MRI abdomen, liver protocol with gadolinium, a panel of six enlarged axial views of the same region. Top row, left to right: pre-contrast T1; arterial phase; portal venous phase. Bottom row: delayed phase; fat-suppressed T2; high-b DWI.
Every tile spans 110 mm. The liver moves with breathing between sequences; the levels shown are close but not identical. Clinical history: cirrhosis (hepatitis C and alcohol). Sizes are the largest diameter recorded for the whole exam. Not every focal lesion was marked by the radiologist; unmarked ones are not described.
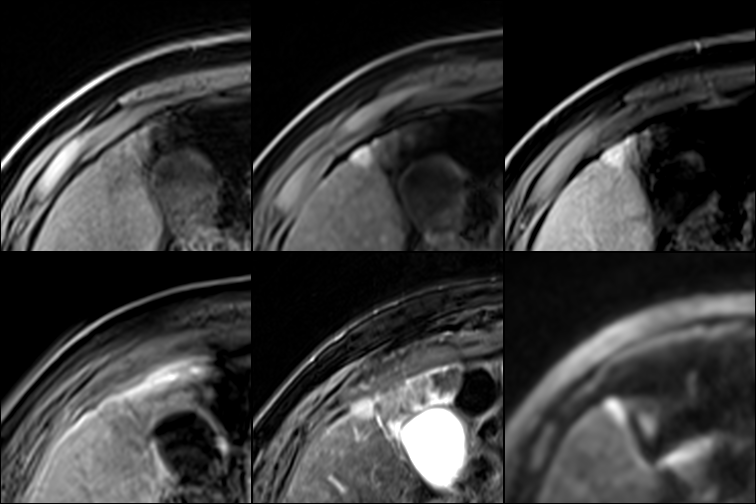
{"findings": "A nodule of 1.2 cm in segment 5 is seen. It is hyperenhancing in the arterial phase. It is brighter than the liver in the portal venous phase and shows no capsule. It is about isointense to the liver in the delayed phase. It is hyperintense on T2. It is brighter than the liver on high b-value diffusion. It cannot be told from the liver on pre-contrast T1. Washout in the portal venous phase was recorded for this lesion but is not obvious on these views.",
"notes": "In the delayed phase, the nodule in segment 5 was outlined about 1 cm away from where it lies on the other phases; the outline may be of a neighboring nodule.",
"impression": "1.2 cm nodule in segment 5. LR-5, definitely HCC. Diagnosed as hepatocellular carcinoma on imaging."}